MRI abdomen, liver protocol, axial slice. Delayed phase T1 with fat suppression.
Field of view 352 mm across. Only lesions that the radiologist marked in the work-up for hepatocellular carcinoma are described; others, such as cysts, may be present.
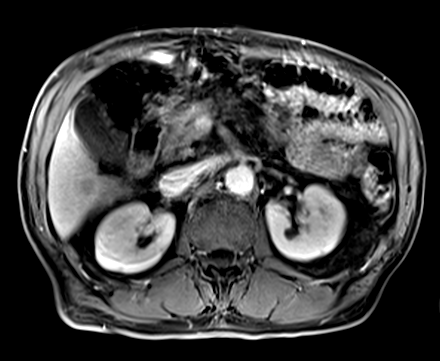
There is a lesion of 3.0 cm in segment 5. It shows washout in the delayed phase. This slice passes off its center.
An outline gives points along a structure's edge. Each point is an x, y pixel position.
The outline of the lesion runs through 86,175 92,176 97,182 94,188 84,187 81,184 81,178.